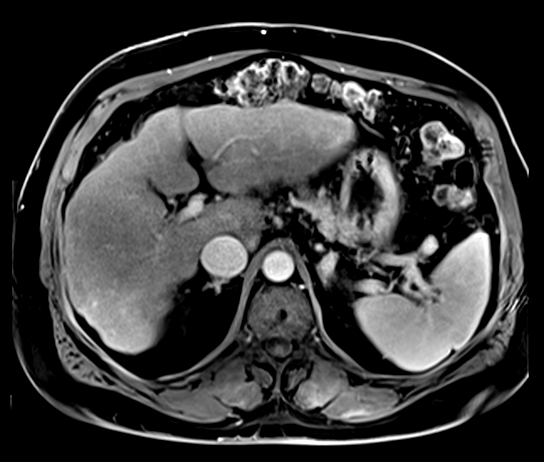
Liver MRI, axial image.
T1 fat-sat after contrast, portal venous phase.
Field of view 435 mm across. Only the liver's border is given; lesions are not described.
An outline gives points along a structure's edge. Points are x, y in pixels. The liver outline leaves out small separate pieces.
The outline of the liver runs through 282,106 311,109 346,119 350,123 350,133 340,148 318,165 279,179 255,179 234,191 225,191 213,183 203,165 203,153 187,138 184,140 184,160 194,172 192,184 181,189 170,189 156,177 144,174 143,185 162,205 162,224 166,229 197,223 215,205 259,202 258,231 251,249 236,233 222,229 198,241 194,269 190,276 180,278 167,287 167,308 157,321 152,340 140,350 119,350 108,345 76,303 70,283 69,212 86,181 118,153 135,144 149,123 160,114 194,113 209,109 267,111.